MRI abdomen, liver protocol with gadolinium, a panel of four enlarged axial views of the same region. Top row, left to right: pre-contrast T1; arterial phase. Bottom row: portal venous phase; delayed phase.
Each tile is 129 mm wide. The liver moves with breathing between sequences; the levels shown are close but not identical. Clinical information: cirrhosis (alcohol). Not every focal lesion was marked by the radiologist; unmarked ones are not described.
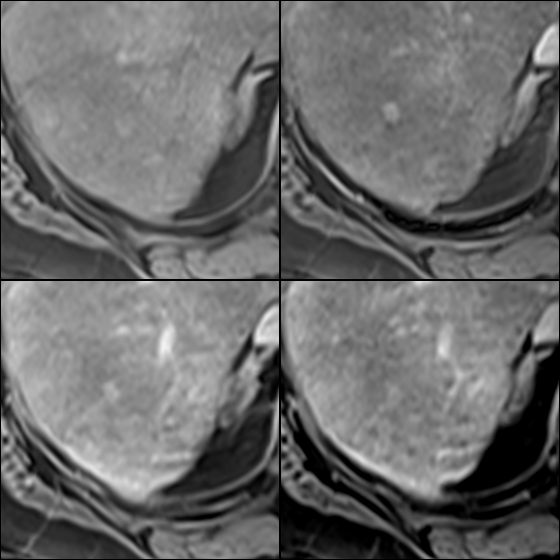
FINDINGS: This image shows an 11 mm segment VII lesion. It enhances more than the liver in the arterial phase. It stays brighter than the liver in the portal venous phase (no washout) and shows no capsule. It has no correlate on pre-contrast T1 or in the delayed phase. Seen only after contrast and without washout or capsule, it fits nodule-like arterial phase hyperenhancement (NAPH).
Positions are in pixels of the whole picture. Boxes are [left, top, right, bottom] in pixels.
On the portal venous phase tile, the lesion lies within [103, 382, 117, 401].
Conclusion: 11 mm segment VII lesion. LR-3, intermediate probability of malignancy. Recorded as a presumed dysplastic nodule; not diagnosed as HCC.